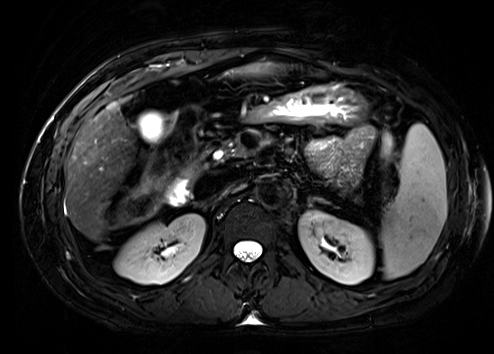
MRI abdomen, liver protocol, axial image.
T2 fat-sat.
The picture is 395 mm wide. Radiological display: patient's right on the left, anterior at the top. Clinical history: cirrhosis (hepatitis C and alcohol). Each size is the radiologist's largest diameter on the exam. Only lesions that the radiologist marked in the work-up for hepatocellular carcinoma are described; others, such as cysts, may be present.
- Findings: This image shows a 12 mm observation in segment 5. It is hyperintense on T2.
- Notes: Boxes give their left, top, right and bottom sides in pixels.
- Position: Position of the observation: left=107, top=102, right=118, bottom=113.